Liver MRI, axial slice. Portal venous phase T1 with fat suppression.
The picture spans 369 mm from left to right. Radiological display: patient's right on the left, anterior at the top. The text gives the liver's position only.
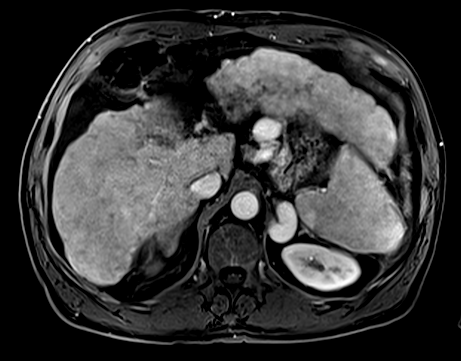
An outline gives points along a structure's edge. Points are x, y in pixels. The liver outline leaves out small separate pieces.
Liver outline: 152,103 162,107 163,126 172,137 203,142 212,136 230,135 232,138 232,149 230,151 229,167 227,169 226,176 222,169 217,166 209,169 198,179 193,181 186,190 196,198 195,207 168,233 166,234 159,231 149,237 139,239 131,252 131,258 128,265 117,279 113,282 96,282 89,279 78,270 68,252 55,215 56,181 64,158 71,146 90,129 99,117 104,114 119,115 138,108 147,108. Another part of it: 261,50 274,51 276,53 296,57 322,74 340,78 345,86 353,93 359,93 365,99 368,99 375,109 382,111 390,122 395,136 394,146 389,157 389,162 383,167 375,163 355,141 350,141 336,130 326,127 317,120 313,114 300,108 296,108 294,110 270,110 257,98 236,116 233,116 222,105 222,97 224,93 220,92 216,88 213,81 222,71 226,63 238,63 242,60 250,60.